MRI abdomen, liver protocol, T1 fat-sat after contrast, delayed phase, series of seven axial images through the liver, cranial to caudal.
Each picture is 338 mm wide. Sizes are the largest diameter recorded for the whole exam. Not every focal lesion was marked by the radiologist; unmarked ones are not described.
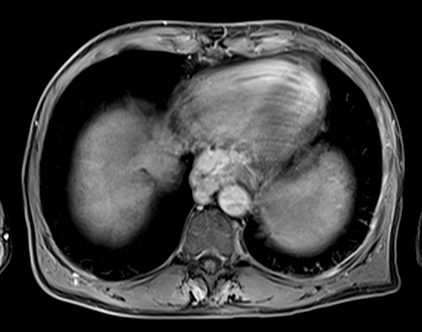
1.
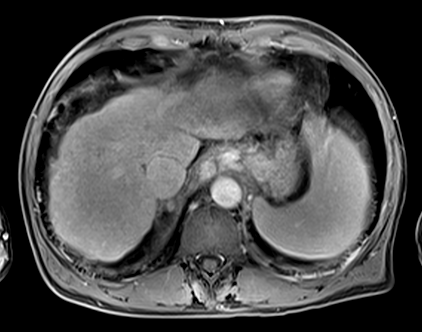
2.
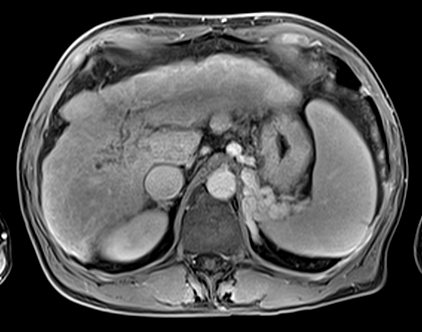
3.
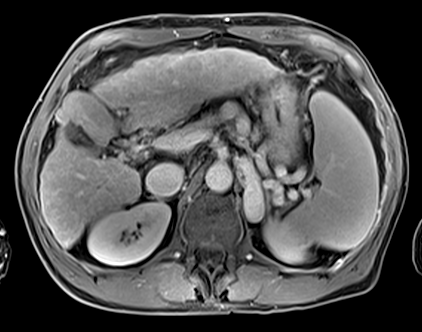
4.
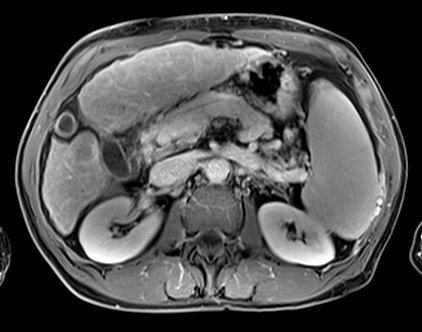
5. A 29 mm segment 5 lesion shows washout in the delayed phase.
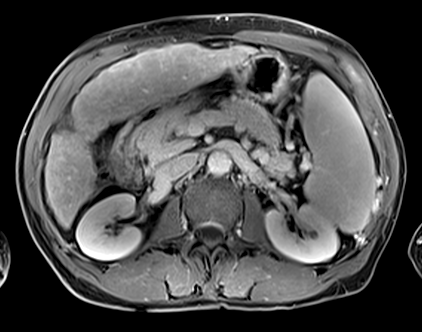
6. The lesion is seen again.
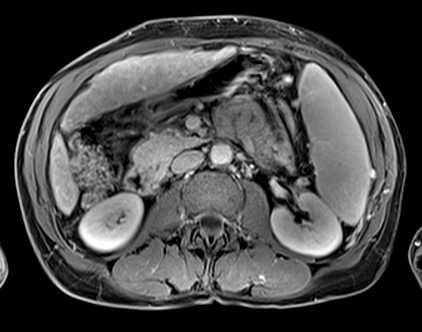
7.
Summary: One lesion marked on this exam: 29 mm segment 5 lesion, LR-5, biopsy-proven HCC. Single tumor, early stage by the Barcelona criteria. Background: cirrhosis. The radiologist recorded extensive cirrhotic distortion, a nodular contour and varices as a sign of portal hypertension.